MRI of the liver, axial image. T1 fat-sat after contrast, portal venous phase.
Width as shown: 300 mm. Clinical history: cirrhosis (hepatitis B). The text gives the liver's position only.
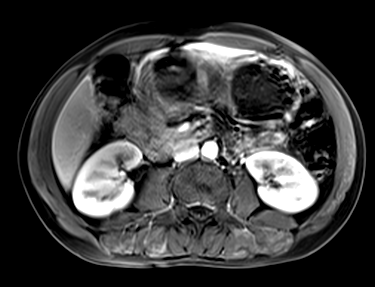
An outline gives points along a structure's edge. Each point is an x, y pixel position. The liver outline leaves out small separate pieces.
Liver outline: 86,77 89,77 91,85 98,96 103,110 101,128 98,134 88,142 83,150 70,190 65,191 58,183 53,173 53,122 55,120 56,113 61,108 65,99. A separate part of the liver in this plane: 198,43 211,44 215,47 227,47 237,50 252,50 252,52 236,58 220,59 218,61 216,59 207,59 203,56 193,55 182,48.